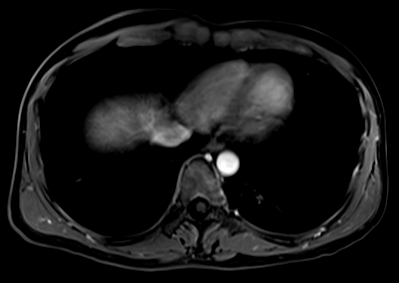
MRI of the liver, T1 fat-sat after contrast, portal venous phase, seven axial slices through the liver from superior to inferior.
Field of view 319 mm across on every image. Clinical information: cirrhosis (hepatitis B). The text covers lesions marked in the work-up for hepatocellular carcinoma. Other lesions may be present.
(1/7)
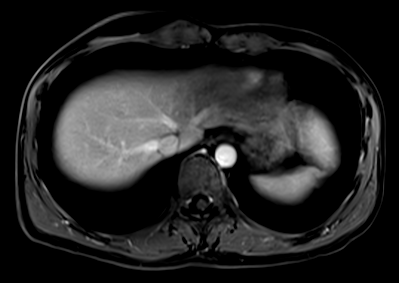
(2/7)
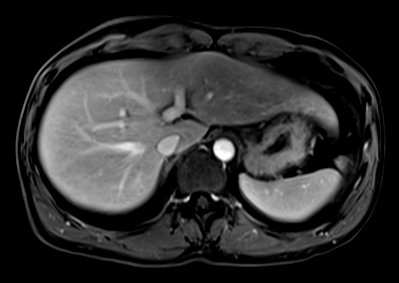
(3/7)
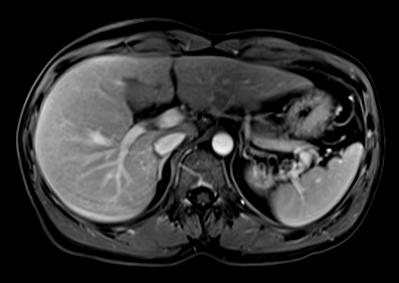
(4/7) A lesion of 18 mm in segment III washes out in the portal venous phase.
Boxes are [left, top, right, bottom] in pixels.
The lesion lies within [211, 90, 229, 110].
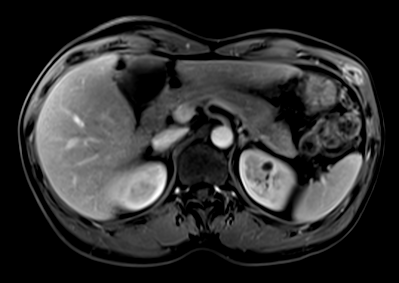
(5/7)
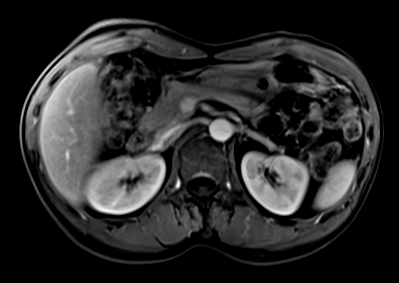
(6/7)
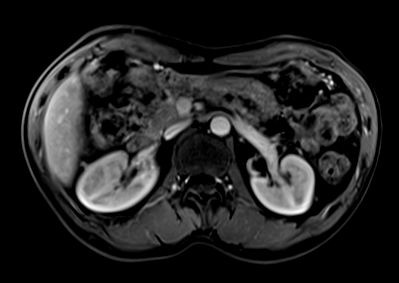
(7/7)
Marked on the whole exam (one): 18 mm segment III lesion, LR-5, biopsy-proven HCC. Recorded pattern: single tumor; Barcelona criteria: very early stage. Background liver as recorded for the exam: mild cirrhotic distortion.